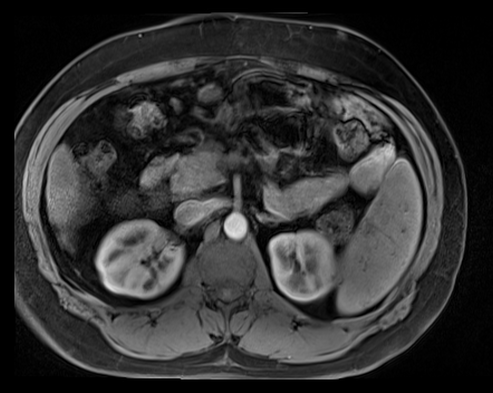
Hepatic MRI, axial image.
Arterial phase T1 with fat suppression.
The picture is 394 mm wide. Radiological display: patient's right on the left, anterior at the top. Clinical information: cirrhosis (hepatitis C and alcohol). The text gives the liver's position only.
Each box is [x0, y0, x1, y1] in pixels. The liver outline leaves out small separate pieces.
Bounding box of the liver: [43, 145, 79, 223].